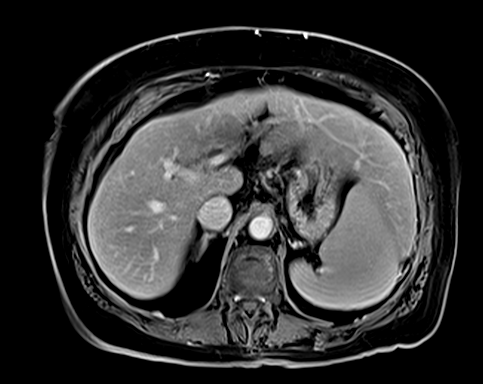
Liver MRI, axial image.
Portal venous phase T1 with fat suppression.
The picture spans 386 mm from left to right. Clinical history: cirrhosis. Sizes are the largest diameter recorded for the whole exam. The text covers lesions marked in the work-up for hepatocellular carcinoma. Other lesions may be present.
Reading: There is a 4.4 cm segment 4 lesion. It washes out in the portal venous phase. It is cut away from its widest part here. The radiologist also recorded an enhancing capsule in the portal venous phase.
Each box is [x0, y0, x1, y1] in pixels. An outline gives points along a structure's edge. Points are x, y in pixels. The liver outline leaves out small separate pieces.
Outline of the lesion: 225,114 228,114 236,119 239,125 238,138 234,143 229,145 221,143 215,137 216,122.
Impression: On the whole exam it was read as LR-5 (definitely HCC). HCC by imaging criteria.
Bounding box of the liver: [90, 93, 411, 293].